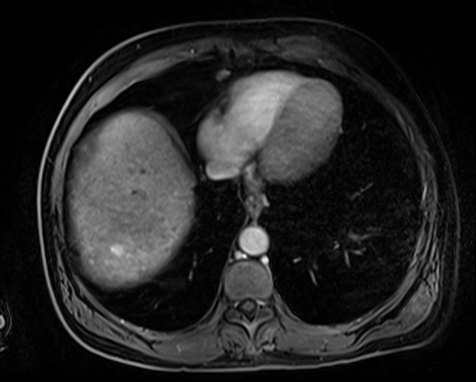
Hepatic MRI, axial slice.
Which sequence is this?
Fat-suppressed T1, arterial phase.
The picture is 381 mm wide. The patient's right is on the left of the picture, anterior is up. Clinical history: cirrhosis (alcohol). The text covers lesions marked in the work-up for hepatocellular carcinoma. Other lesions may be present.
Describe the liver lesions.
Lesion of 13 mm in segment 7. It enhances more than the liver in the arterial phase.
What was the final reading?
Reading of the full exam: LI-RADS LR-2. Recorded as a hemangioma.